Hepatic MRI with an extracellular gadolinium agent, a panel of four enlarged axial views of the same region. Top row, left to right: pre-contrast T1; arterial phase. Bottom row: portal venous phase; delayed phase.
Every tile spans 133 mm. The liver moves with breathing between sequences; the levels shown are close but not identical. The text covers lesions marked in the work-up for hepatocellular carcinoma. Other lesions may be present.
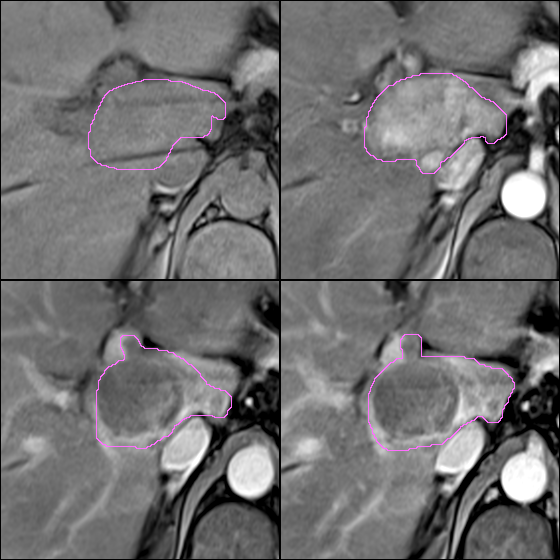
Findings: This image shows a 70 mm segment I mass. It has nearly the same signal as the liver on pre-contrast T1. It enhances more than the liver in the arterial phase. It washes out in the portal venous phase and has an enhancing capsule. It washes out in the delayed phase.
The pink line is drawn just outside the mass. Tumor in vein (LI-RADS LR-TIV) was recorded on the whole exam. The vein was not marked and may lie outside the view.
Conclusion: 70 mm segment I mass. Also recorded: mosaic architecture. Recorded as hepatocellular carcinoma.